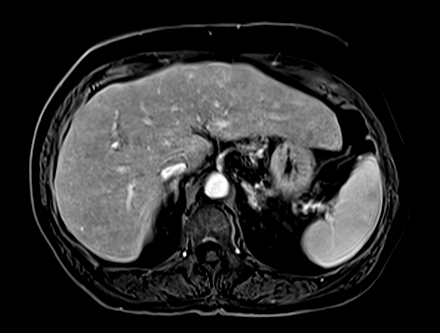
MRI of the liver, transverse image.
Fat-suppressed T1, portal venous phase.
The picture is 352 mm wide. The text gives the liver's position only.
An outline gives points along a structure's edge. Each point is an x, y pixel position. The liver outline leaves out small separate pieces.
Liver outline: 190,66 244,66 251,68 279,87 304,96 330,111 340,129 340,141 335,147 325,147 276,129 257,129 249,135 226,139 220,134 210,132 205,121 201,124 200,129 191,125 190,130 209,144 211,152 196,163 177,160 160,172 156,200 147,222 146,237 132,257 101,254 80,240 60,207 57,173 62,164 62,151 72,123 100,92 123,84 147,81 169,69 188,68.